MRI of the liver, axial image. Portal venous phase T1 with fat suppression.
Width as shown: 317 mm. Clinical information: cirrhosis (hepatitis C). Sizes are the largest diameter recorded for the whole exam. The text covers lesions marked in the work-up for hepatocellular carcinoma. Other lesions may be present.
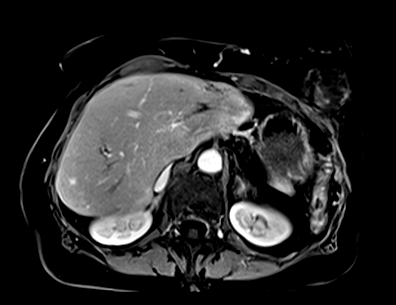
Description: There is an observation of 32 mm in the liver. It is about isointense to the liver in the portal venous phase and has an enhancing capsule. It is cut away from its widest part here. The radiologist also recorded washout in the portal venous phase, which is at most subtle on this image.
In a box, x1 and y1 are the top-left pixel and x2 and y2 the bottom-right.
Position of the observation: x1=224 y1=96 x2=251 y2=119.